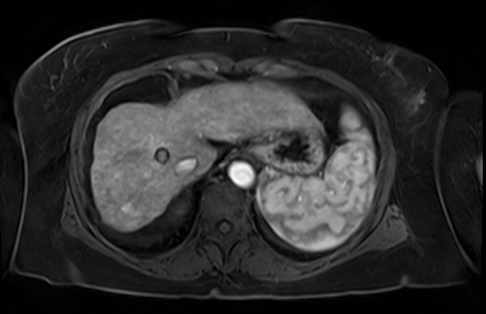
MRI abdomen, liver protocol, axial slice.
T1 fat-sat after contrast, arterial phase.
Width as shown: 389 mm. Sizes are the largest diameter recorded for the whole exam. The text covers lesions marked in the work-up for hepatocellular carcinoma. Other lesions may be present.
Findings: This image shows an 11 mm observation in segment VIII. It is hyperenhancing in the arterial phase.
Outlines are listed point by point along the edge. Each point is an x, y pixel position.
Outline of the observation: (127, 202) (130, 203) (130, 209) (128, 212) (125, 212) (122, 210) (122, 206).
Impression: On the whole exam it was read as LI-RADS LR-3. Recorded as a presumed dysplastic nodule; not diagnosed as HCC.